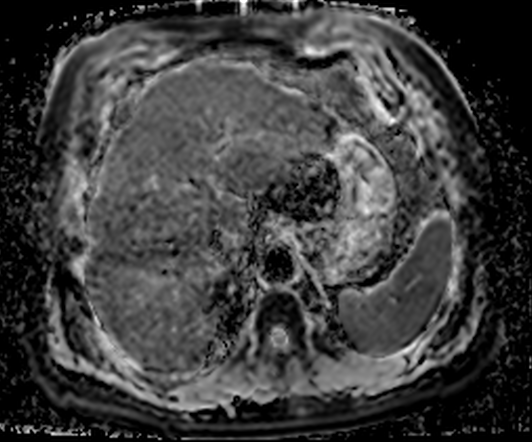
MRI of the liver, axial slice.
Apparent diffusion coefficient map.
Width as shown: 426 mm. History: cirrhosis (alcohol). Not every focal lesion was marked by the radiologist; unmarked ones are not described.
This patient had no HCC.